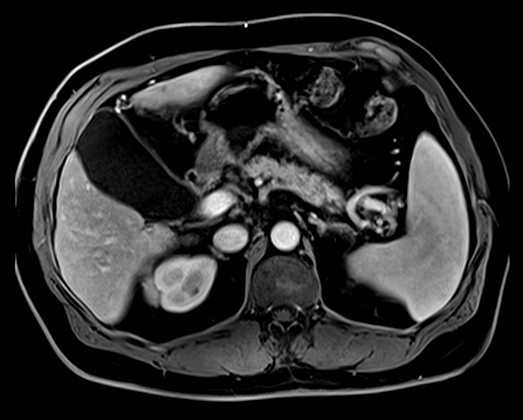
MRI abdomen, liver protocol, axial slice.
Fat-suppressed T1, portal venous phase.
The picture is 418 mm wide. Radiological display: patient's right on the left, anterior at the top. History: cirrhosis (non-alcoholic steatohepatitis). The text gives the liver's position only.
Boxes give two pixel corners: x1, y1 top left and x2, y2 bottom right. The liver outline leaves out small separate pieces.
Bounding box of the liver: x1=57 y1=156 x2=182 y2=316. Another part of it: x1=129 y1=69 x2=220 y2=110.